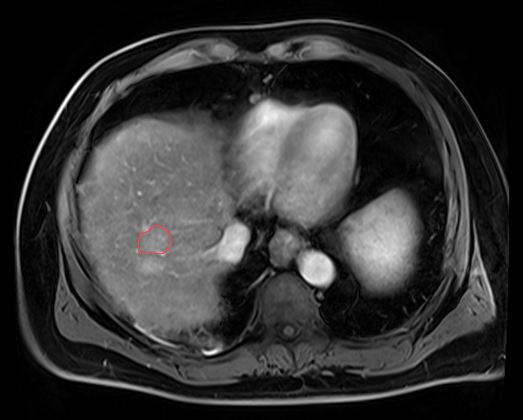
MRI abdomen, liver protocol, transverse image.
Arterial phase T1 with fat suppression.
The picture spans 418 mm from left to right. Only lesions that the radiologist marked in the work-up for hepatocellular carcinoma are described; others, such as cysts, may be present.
Lesion of 2.6 cm in segment 8. It is brighter than the liver in the arterial phase.
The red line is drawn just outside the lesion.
Reading of the full exam: LI-RADS category LR-3 (intermediate probability of malignancy). Recorded as a presumed dysplastic nodule; not diagnosed as HCC.